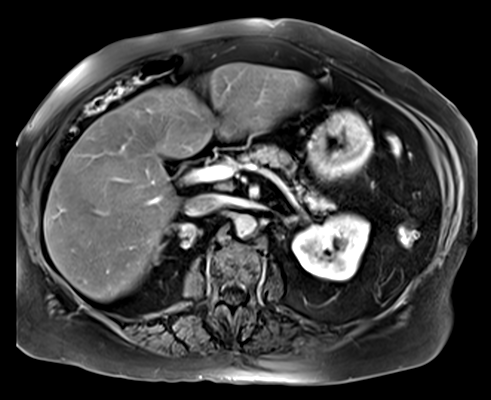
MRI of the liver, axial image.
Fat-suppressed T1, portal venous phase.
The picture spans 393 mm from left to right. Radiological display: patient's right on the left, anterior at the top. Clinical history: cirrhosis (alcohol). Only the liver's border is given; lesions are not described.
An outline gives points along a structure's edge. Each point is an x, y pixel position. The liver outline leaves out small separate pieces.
The liver's border passes through 232,65 267,65 282,71 294,72 303,84 306,92 281,119 267,129 262,135 253,141 245,141 243,143 228,143 218,135 217,108 214,103 209,103 204,108 210,125 210,136 208,138 207,145 196,153 174,156 171,159 171,169 180,185 180,209 155,267 126,297 119,300 93,298 83,294 67,272 53,258 52,252 47,246 43,235 44,202 58,172 65,151 86,126 92,123 100,115 105,114 115,107 144,93 156,92 164,87 172,86 174,84 204,81 218,68.